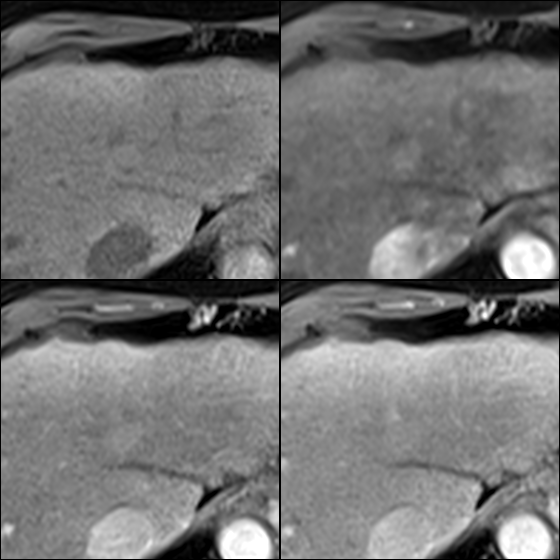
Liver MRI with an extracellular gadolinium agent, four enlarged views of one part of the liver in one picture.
Top row, left to right: pre-contrast T1; arterial phase. Bottom row: portal venous phase; delayed phase.
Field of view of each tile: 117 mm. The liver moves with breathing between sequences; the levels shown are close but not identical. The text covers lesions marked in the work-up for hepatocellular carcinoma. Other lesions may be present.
This image shows a 1.6 cm segment IV lesion. It is slightly brighter than the liver on pre-contrast T1. It is hyperintense in the arterial phase. It has no correlate in the portal venous phase or in the delayed phase. LR-3, intermediate probability of malignancy. Recorded as a presumed dysplastic nodule; not diagnosed as HCC.